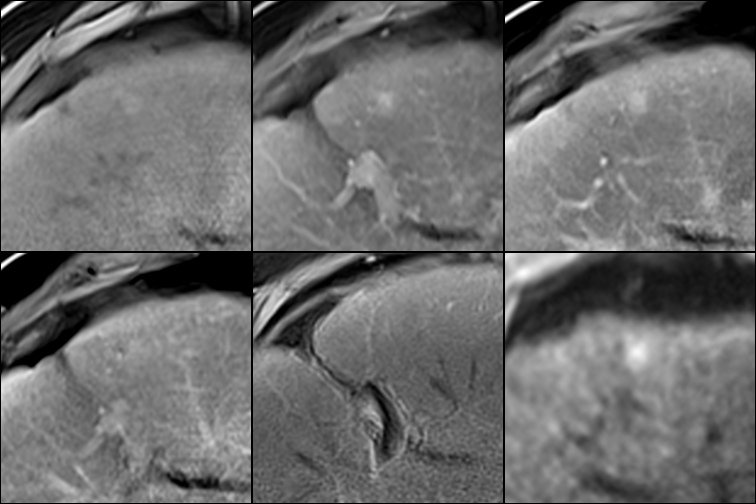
MRI of the liver with extracellular contrast, a panel of six enlarged axial views of the same region.
Top row, left to right: pre-contrast T1; arterial phase; portal venous phase. Bottom row: delayed phase; fat-suppressed T2; high-b DWI.
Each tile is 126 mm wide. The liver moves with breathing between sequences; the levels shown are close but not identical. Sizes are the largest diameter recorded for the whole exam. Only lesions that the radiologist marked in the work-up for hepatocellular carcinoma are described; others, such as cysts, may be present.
There is a segment II nodule. It has nearly the same signal as the liver on pre-contrast T1. It is hyperenhancing in the arterial phase. It stays brighter than the liver in the portal venous phase (no washout) and has no enhancing capsule. It shows no washout in the delayed phase. It is brighter than the liver on high b-value diffusion. It is not visible on T2. It is cut away from its widest part on these views.
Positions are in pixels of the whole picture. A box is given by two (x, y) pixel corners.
Position of the nodule on the delayed phase tile: (127, 343)-(144, 367). Major LI-RADS features recorded: arterial phase hyperenhancement. LR-4 (probably HCC). The major features alone give LR-3; ancillary features allow a step up to LR-4. The radiologist's working diagnosis was a dysplastic nodule.